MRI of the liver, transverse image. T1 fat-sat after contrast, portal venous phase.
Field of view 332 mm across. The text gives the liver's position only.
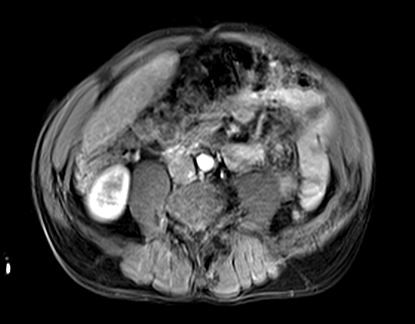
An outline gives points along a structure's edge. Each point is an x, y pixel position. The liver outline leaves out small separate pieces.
The outline of the liver runs through (167, 54) (172, 59) (168, 72) (152, 84) (149, 88) (149, 97) (134, 114) (131, 120) (118, 128) (107, 141) (95, 147) (87, 148) (84, 142) (84, 131) (87, 123) (98, 111) (108, 96) (129, 75).